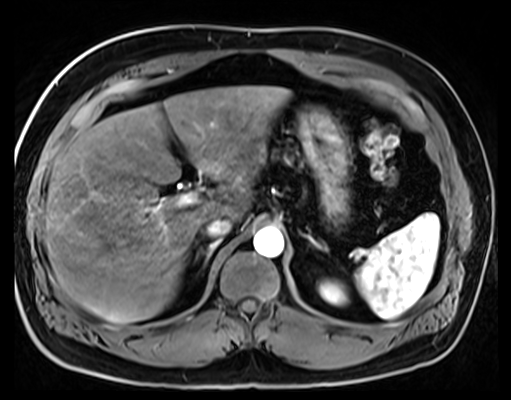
Liver MRI, axial image.
Fat-suppressed T1, arterial phase.
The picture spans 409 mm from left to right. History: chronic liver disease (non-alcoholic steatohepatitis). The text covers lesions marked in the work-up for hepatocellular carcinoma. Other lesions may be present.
- Impression: No hepatocellular carcinoma was diagnosed in this patient.
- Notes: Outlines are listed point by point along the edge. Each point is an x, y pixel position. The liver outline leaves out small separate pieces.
The liver's border passes through (229, 87) (275, 87) (290, 92) (266, 121) (263, 135) (264, 157) (245, 183) (245, 200) (240, 213) (237, 217) (229, 213) (214, 213) (202, 218) (197, 223) (180, 258) (176, 286) (170, 296) (150, 314) (134, 319) (107, 317) (80, 303) (67, 289) (47, 236) (48, 203) (51, 197) (52, 185) (66, 158) (88, 133) (100, 125) (122, 114) (158, 104) (164, 122) (166, 149) (178, 165) (178, 174) (170, 182) (155, 181) (147, 177) (141, 178) (153, 189) (156, 197) (156, 201) (145, 213) (144, 219) (150, 222) (163, 210) (176, 210) (193, 206) (199, 203) (204, 195) (220, 182) (207, 177) (192, 162) (173, 127) (163, 102) (184, 93).